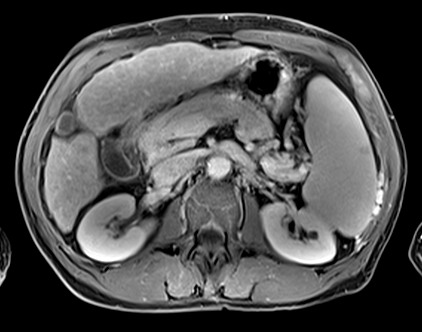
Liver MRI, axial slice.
Delayed phase T1 with fat suppression.
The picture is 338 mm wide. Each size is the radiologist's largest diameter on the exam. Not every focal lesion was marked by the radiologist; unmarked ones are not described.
A nodule of 29 mm in segment 5 is seen. It has nearly the same signal as the liver in the delayed phase. The radiologist also recorded an enhancing capsule in the delayed phase. Washout in the delayed phase was recorded for this lesion and is subtle at most on this image.
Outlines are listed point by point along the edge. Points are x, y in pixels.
Outline of the nodule: 85,134 92,136 95,140 95,154 93,158 76,158 71,156 69,153 69,144 80,135. Reading of the full exam: LR-5 (definitely HCC). Biopsy: well differentiated hepatocellular carcinoma.